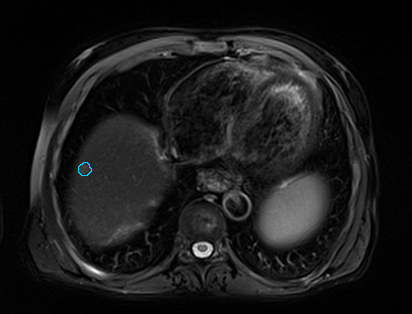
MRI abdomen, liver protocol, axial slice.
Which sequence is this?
T2 fat-sat.
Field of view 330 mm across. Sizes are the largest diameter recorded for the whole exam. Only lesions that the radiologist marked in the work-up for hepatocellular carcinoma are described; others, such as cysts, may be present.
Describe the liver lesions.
Lesion of 12 mm in segment 7. It is hyperintense on T2. This slice passes off its center.
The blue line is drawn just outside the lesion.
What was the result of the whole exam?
On the whole exam it was read as LI-RADS LR-4. The radiologist's working diagnosis was a dysplastic nodule.